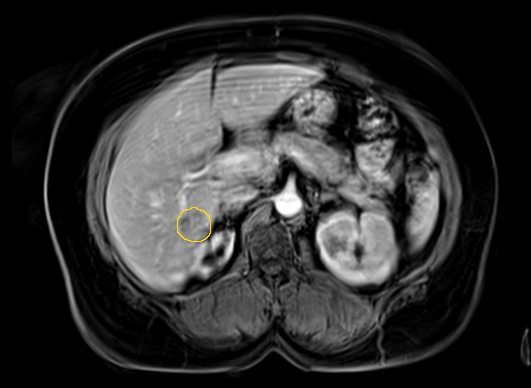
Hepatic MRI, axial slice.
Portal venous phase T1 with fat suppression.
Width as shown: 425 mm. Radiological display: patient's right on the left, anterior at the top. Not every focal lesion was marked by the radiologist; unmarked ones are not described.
{"findings": "This image shows a 3.0 cm mass in segment VII. It washes out in the portal venous phase.",
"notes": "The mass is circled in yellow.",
"impression": "Reading of the full exam: LR-5 (definitely HCC). Biopsy: well differentiated hepatocellular carcinoma."}